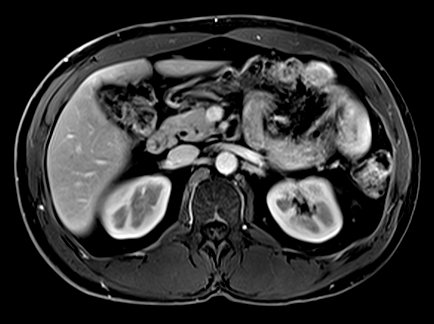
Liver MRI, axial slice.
Portal venous phase T1 with fat suppression.
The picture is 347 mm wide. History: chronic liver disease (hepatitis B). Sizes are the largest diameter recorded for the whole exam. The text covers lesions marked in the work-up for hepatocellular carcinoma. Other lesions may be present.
Summary: No hepatocellular carcinoma was diagnosed in this patient.
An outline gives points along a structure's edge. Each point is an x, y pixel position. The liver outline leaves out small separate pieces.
The liver's border passes through 138,60 145,60 147,62 150,68 150,74 148,76 142,76 135,81 126,80 123,83 105,80 95,87 94,101 98,113 111,127 122,133 126,141 126,159 122,167 101,190 98,196 91,228 81,233 77,232 72,230 65,223 53,199 49,160 53,135 62,120 63,114 71,105 84,81 90,75 96,74 101,69 114,68 116,66 136,62. A separate part of the liver in this plane: 163,60 169,60 171,62 227,62 223,62 215,67 196,71 194,73 169,74 157,70 157,63.